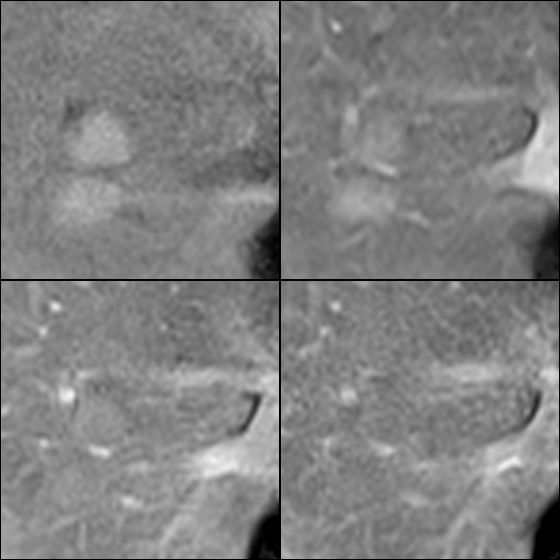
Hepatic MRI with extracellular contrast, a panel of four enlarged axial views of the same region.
Tiles from left to right. Upper row: pre-contrast T1; arterial phase. Lower row: portal venous phase; delayed phase.
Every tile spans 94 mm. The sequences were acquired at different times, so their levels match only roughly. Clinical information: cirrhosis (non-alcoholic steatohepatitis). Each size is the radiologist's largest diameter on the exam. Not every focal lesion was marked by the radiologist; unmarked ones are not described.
This image shows a 26 mm observation in segment 8. It is hyperintense on pre-contrast T1. It is hyperintense in the arterial phase. It does not wash out in the portal venous phase and shows no capsule. It is not visible in the delayed phase. It is cut away from its widest part on these views.
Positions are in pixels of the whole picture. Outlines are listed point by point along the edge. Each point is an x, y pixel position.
Outline of the observation on the arterial phase tile: 375,121 393,123 401,136 403,151 393,163 371,165 359,158 353,148 353,143 364,136. Outline of the observation on the pre-contrast T1 tile: 92,111 108,111 112,115 113,124 124,135 124,143 131,153 128,162 88,167 68,154 68,135 72,127 82,125. Major LI-RADS features recorded: arterial phase hyperenhancement. LR-3, intermediate probability of malignancy. The major features alone would give LR-4; the radiologist chose one step lower. Recorded as a presumed dysplastic nodule; not diagnosed as HCC.